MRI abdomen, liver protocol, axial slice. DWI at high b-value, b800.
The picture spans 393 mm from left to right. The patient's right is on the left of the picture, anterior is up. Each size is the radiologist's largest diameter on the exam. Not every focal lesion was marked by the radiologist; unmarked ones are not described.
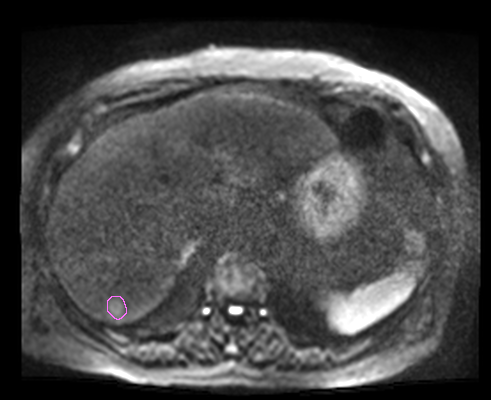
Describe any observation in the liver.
There is a nodule of 16 mm in segment VII. It has high signal on high b-value diffusion.
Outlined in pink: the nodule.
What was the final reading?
With all sequences, the radiologist's category is LR-5 (definitely HCC). HCC by imaging criteria.